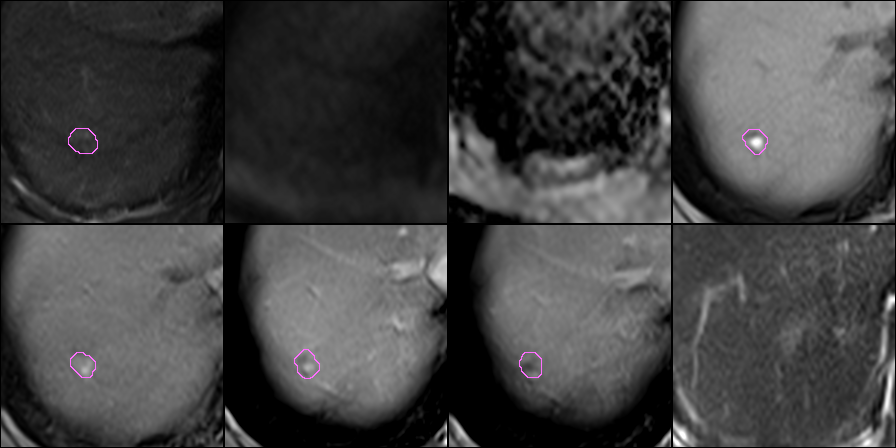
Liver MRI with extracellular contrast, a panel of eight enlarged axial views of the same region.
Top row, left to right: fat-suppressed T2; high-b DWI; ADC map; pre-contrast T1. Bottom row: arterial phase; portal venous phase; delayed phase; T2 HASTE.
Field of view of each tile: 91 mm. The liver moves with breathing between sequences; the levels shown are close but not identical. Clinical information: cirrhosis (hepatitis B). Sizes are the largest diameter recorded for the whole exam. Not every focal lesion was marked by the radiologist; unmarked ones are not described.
- Findings: A 10 mm segment VII lesion is seen. It is visible on T2. It is hyperintense on pre-contrast T1. It is hyperintense in the arterial phase. It has nearly the same signal as the liver in the portal venous phase and shows no capsule. It washes out in the delayed phase. It is not visible on high b-value diffusion or on the ADC map. No restricted diffusion is seen.
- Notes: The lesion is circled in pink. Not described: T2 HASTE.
- Impression: 10 mm lesion in segment VII. Major features: arterial phase hyperenhancement and washout. Also recorded: blood products in the lesion. LR-5 (definitely HCC). HCC by imaging criteria.